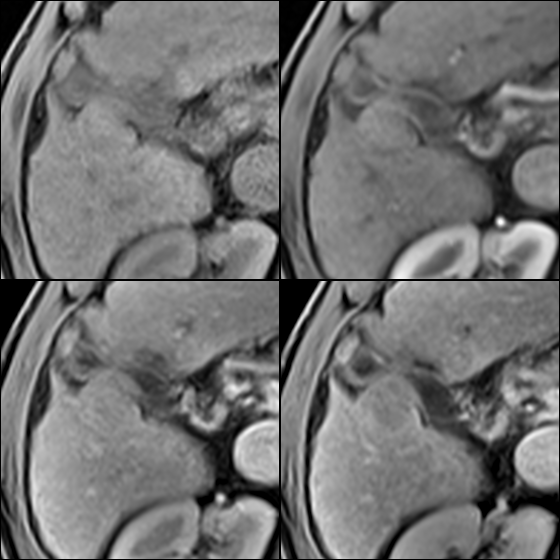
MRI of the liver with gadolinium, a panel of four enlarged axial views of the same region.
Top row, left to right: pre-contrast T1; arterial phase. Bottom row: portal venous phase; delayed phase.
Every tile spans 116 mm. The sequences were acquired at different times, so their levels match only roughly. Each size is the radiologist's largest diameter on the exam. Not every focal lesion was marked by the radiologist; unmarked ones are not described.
There is a lesion of 29 mm in segment V. It has nearly the same signal as the liver on pre-contrast T1. It is hyperintense in the arterial phase. It has nearly the same signal as the liver in the portal venous phase. It shows washout in the delayed phase. An enhancing capsule was recorded for this lesion.
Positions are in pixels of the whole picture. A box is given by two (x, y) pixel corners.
Position of the lesion on the arterial phase tile: (358, 104)-(411, 149). Major LI-RADS features recorded: arterial phase hyperenhancement, washout and an enhancing capsule. LR-5, definitely HCC. Tissue diagnosis: well differentiated HCC.